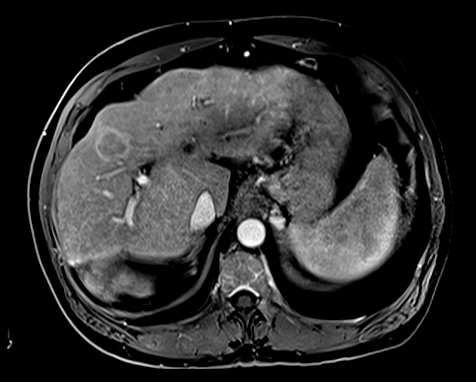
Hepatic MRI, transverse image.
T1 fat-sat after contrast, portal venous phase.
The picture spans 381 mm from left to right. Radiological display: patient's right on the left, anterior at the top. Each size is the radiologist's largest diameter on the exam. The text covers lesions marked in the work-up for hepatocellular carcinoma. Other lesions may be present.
A 28 mm segment VIII observation is seen. It has nearly the same signal as the liver in the portal venous phase and is bordered by an enhancing capsule.